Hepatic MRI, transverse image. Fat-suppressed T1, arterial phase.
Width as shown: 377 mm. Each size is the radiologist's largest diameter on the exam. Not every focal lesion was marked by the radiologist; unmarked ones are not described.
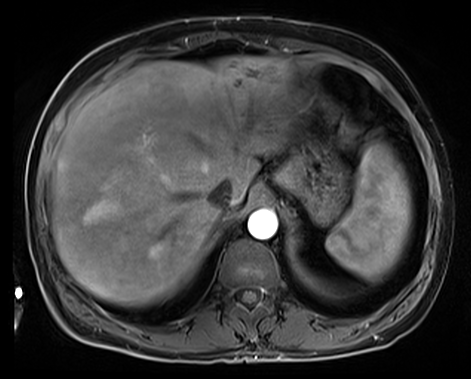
Summary: This patient had no HCC. Chronic liver disease without cirrhosis.